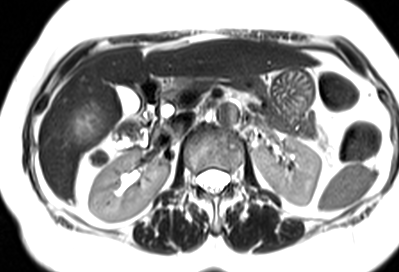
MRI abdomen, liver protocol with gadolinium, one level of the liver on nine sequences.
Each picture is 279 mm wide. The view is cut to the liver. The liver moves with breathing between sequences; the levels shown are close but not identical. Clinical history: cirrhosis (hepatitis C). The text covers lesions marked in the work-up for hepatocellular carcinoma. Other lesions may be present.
(1/9) T2 HASTE.
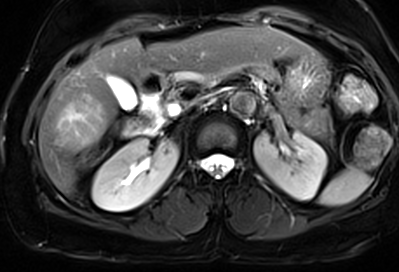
(2/9) Fat-suppressed T2. A lesion of 4.7 cm in segment 5 has high signal on T2.
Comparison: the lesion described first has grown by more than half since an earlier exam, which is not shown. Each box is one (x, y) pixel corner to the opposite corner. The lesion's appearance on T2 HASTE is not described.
Bounding box of the lesion: (58, 96) to (105, 150).
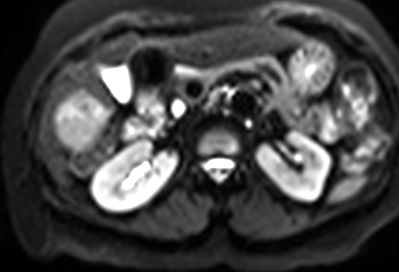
(3/9) Diffusion-weighted, low b-value, b40. Position of the lesion: (58, 103) to (110, 151).
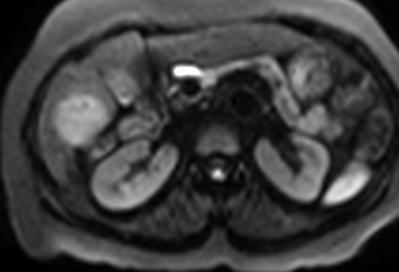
(4/9) DWI at high b-value (b = 800). The lesion is brighter than the liver on high b-value diffusion. Bounding box of the lesion: (58, 103) to (110, 151).
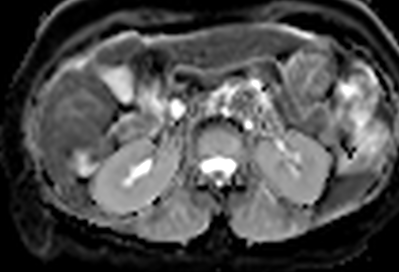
(5/9) Apparent diffusion coefficient map. The lesion can be seen on the ADC map. Bounding box of the lesion: (55, 91) to (110, 135).
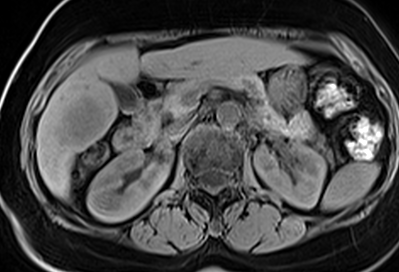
(6/9) Unenhanced T1 fat-sat. The lesion is darker than the liver on pre-contrast T1. Position of the lesion: (60, 100) to (104, 143).
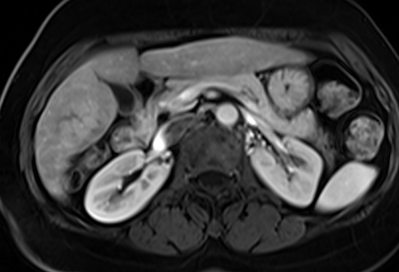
(7/9) Fat-suppressed T1, arterial phase. The lesion enhances more than the liver in the arterial phase. The lesion lies within (60, 100) to (106, 146).
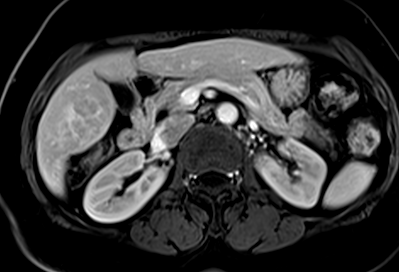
(8/9) Fat-suppressed T1, portal venous phase. The lesion shows subtle washout in the portal venous phase. Position of the lesion: (57, 98) to (107, 151).
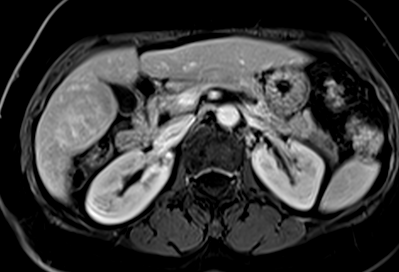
(9/9) T1 fat-sat after contrast, delayed phase. The lesion is about isointense to the liver in the delayed phase. The lesion lies within (59, 100) to (108, 146).
An enhancing capsule was recorded for this lesion. Also recorded: mosaic architecture. LR-5, definitely HCC. Tissue diagnosis: well differentiated HCC.